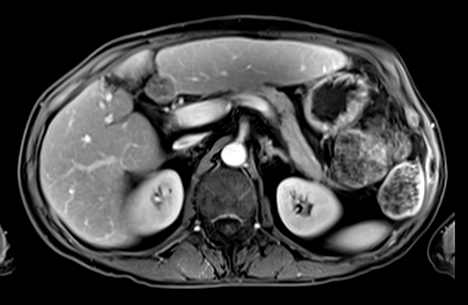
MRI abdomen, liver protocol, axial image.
Delayed phase T1 with fat suppression.
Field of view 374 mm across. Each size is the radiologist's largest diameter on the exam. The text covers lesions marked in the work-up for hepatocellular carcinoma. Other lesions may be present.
{"findings": "This image shows an observation of 2.6 cm in segment 3. It is darker than the liver in the delayed phase (washout). The radiologist also recorded an enhancing capsule in the delayed phase.",
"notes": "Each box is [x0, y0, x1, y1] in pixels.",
"position": "Position of the observation: [146, 74, 177, 101].", "impression": "On the whole exam it was read as LI-RADS LR-5. Biopsy showed poorly differentiated hepatocellular carcinoma."}